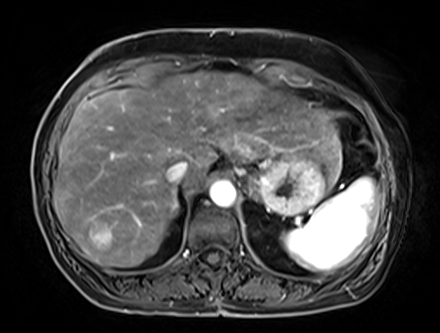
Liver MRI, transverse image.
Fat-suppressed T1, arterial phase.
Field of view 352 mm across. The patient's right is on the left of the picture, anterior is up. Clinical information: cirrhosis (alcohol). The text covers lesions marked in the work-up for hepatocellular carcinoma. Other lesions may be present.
Reading: There is a 30 mm segment 7 mass. It shows arterial phase hyperenhancement.
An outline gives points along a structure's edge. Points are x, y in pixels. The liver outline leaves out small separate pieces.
IMPRESSION: With all sequences, the radiologist's category is LI-RADS category LR-5 (definitely HCC). HCC by imaging criteria.
The liver's border passes through (186, 78) (231, 78) (240, 80) (261, 90) (271, 98) (314, 110) (324, 118) (334, 135) (337, 143) (337, 157) (335, 162) (332, 166) (329, 166) (314, 156) (297, 152) (246, 154) (235, 151) (224, 151) (216, 155) (207, 164) (191, 186) (186, 186) (188, 162) (186, 160) (179, 160) (166, 167) (166, 180) (172, 186) (170, 200) (166, 206) (157, 238) (146, 254) (138, 261) (121, 262) (102, 259) (90, 253) (72, 237) (61, 217) (62, 175) (65, 167) (68, 144) (75, 126) (85, 112) (104, 98) (123, 92) (158, 91).